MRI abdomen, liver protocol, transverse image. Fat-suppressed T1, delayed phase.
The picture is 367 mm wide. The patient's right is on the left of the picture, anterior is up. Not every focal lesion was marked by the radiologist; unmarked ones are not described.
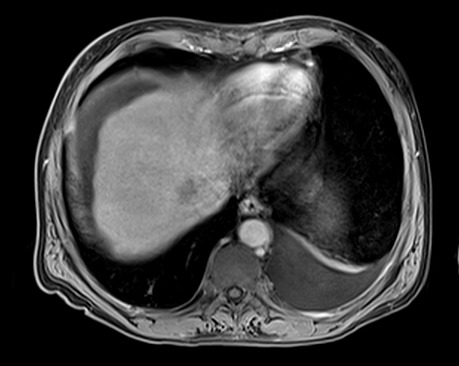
Reading: There is a 2.8 cm lesion in segment VIII. It is darker than the liver in the delayed phase. This slice passes off its center. The radiologist also recorded an enhancing capsule in the delayed phase.